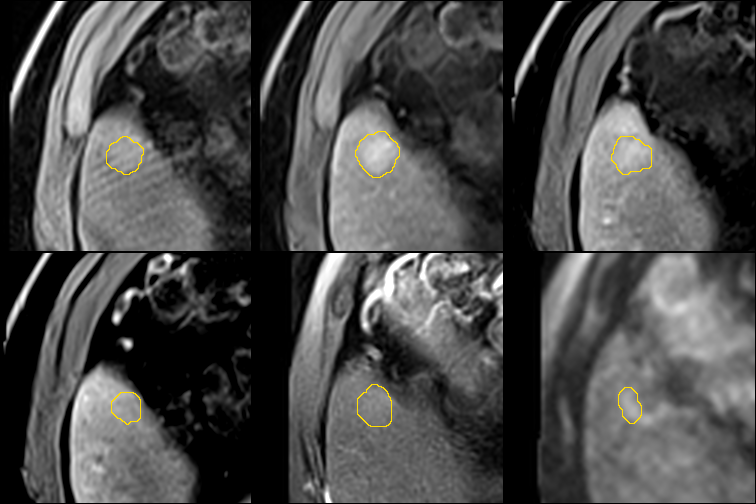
MRI abdomen, liver protocol with gadolinium, six enlarged views of one part of the liver in one picture.
Top row, left to right: pre-contrast T1; arterial phase; portal venous phase. Bottom row: delayed phase; fat-suppressed T2; high-b DWI.
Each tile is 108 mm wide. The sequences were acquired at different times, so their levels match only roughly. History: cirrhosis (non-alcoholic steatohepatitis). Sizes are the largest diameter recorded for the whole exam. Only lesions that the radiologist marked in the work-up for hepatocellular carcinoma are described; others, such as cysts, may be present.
Findings: This image shows an 18 mm nodule in segment V. It is visible on pre-contrast T1. It shows arterial phase hyperenhancement. It stays brighter than the liver in the portal venous phase (no washout) and shows no capsule. It does not wash out in the delayed phase. It is mildly hyperintense on T2. It is brighter than the liver on high b-value diffusion.
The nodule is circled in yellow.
Impression: 18 mm segment V nodule. Major features: arterial phase hyperenhancement. LR-4 (probably HCC). The major features alone give LR-3; ancillary features allow a step up to LR-4. Recorded as a presumed dysplastic nodule; not diagnosed as HCC.